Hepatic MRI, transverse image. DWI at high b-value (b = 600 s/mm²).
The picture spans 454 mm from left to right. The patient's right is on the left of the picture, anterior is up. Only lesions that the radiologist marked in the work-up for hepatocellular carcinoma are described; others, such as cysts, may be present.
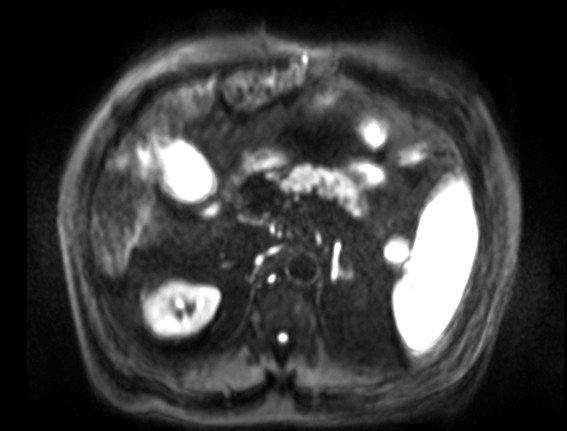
FINDINGS: There is a mass of 4.8 cm in segment 5. It has high signal on high b-value diffusion.